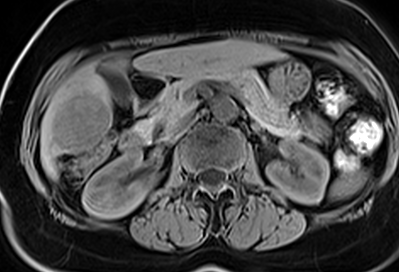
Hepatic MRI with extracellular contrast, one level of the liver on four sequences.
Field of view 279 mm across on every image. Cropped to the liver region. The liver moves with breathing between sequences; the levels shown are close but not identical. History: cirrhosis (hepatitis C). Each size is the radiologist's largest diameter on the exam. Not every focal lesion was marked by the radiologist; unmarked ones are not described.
Image 1 of 4: Fat-suppressed T1 before contrast. A 47 mm mass in segment V is darker than the liver on pre-contrast T1.
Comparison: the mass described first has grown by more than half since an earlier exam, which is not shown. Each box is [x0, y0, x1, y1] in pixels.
Bounding box of the mass: [52, 94, 109, 149].
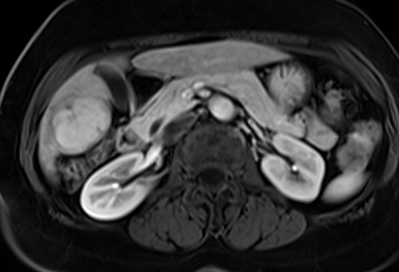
Image 2 of 4: Arterial phase T1 with fat suppression. The mass shows arterial phase hyperenhancement. Position of the mass: [53, 95, 110, 154].
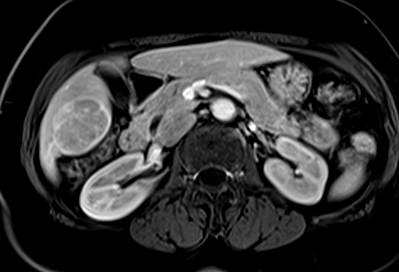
Image 3 of 4: T1 fat-sat after contrast, portal venous phase. The mass washes out in the portal venous phase and is bordered by an enhancing capsule. Position of the mass: [52, 98, 109, 155].
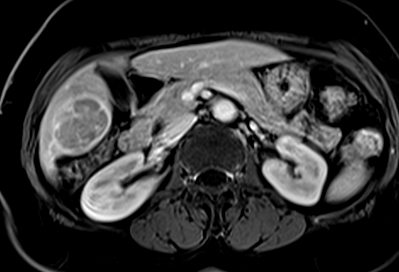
Image 4 of 4: Delayed phase T1 with fat suppression. The mass shows washout in the delayed phase and is bordered by an enhancing capsule. The mass lies within [54, 96, 109, 153].
IMPRESSION: 47 mm segment V mass. Major LI-RADS features recorded: arterial phase hyperenhancement, washout, an enhancing capsule and threshold growth. Also recorded: mosaic architecture. LR-5 (definitely HCC). Biopsy showed well differentiated hepatocellular carcinoma.